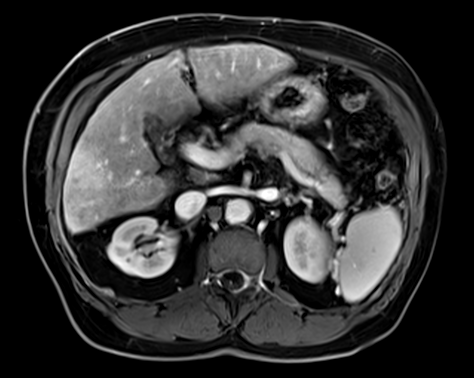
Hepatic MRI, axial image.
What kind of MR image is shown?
Fat-suppressed T1, portal venous phase.
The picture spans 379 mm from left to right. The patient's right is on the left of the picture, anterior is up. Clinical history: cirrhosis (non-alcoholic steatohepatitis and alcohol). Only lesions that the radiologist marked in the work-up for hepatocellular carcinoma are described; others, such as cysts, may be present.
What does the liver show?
There is a mass of 6.3 cm in segments 5, 6, 7 and 8. It stays brighter than the liver in the portal venous phase (no washout) and shows no capsule. It is cut away from its widest part here.
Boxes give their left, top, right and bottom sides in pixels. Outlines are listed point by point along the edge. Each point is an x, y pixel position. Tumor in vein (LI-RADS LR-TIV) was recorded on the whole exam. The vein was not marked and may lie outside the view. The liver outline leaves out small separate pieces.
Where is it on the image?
Position of the mass: left=69, top=154, right=105, bottom=192.
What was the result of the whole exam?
Biopsy: hepatocellular carcinoma.
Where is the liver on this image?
The liver's border passes through (190, 49) (268, 50) (279, 53) (288, 59) (291, 64) (275, 71) (264, 79) (244, 86) (220, 103) (215, 103) (203, 95) (199, 95) (196, 98) (197, 110) (178, 120) (170, 119) (157, 110) (147, 109) (140, 121) (140, 138) (144, 150) (153, 163) (150, 175) (154, 179) (165, 183) (162, 193) (150, 204) (120, 208) (95, 218) (78, 229) (74, 229) (66, 212) (66, 184) (69, 180) (74, 157) (83, 144) (96, 114) (112, 95) (146, 67) (150, 67) (177, 53) (181, 53) (181, 61) (177, 69) (178, 83) (191, 92) (197, 92) (197, 71) (191, 59).